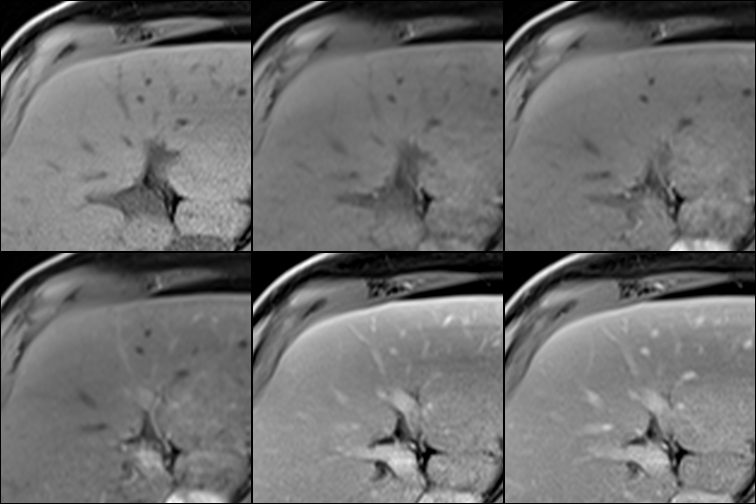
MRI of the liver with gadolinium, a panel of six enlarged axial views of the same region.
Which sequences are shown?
Tiles from left to right. Upper row: pre-contrast T1; arterial phase, first of three in one breath-hold; arterial phase, second of three in one breath-hold. Lower row: arterial phase, third of three in one breath-hold; portal venous phase; delayed phase.
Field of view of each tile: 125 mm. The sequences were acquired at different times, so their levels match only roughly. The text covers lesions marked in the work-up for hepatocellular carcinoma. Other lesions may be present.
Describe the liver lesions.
No HCC was found on this exam. Chronic liver disease without cirrhosis.